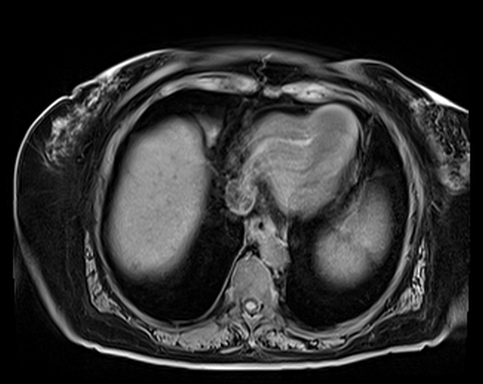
MRI abdomen, liver protocol, transverse image.
Fat-suppressed T1 before contrast.
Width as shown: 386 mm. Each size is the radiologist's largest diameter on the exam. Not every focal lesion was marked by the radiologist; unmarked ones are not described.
- Findings: 12 mm segment 7 lesion. It is darker than the liver on pre-contrast T1.